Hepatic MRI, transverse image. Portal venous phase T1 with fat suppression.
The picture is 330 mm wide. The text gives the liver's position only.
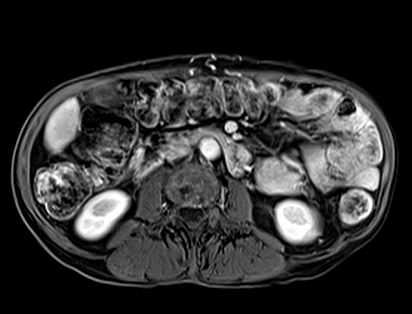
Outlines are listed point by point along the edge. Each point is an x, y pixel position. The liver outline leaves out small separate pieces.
The liver's border passes through 71,99 76,102 76,119 74,121 73,133 70,139 63,146 52,150 47,141 47,125 50,117 63,104.